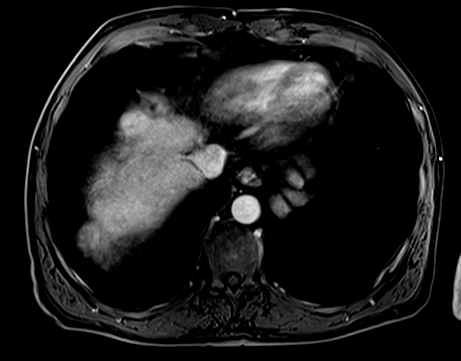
Hepatic MRI, axial slice.
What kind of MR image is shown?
Fat-suppressed T1, portal venous phase.
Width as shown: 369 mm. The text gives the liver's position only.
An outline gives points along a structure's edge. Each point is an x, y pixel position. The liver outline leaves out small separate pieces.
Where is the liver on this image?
The liver's border passes through 147,93 162,96 169,102 180,117 183,117 203,128 206,134 206,140 193,151 179,153 177,156 181,160 194,164 198,168 205,178 205,185 193,191 174,207 158,229 153,239 119,243 114,249 119,258 117,264 111,270 99,269 92,260 84,258 80,249 75,246 75,239 78,232 92,220 92,215 87,206 87,197 89,195 93,169 102,156 111,135 120,127 121,117 126,114 129,103 135,100 140,100 142,96.